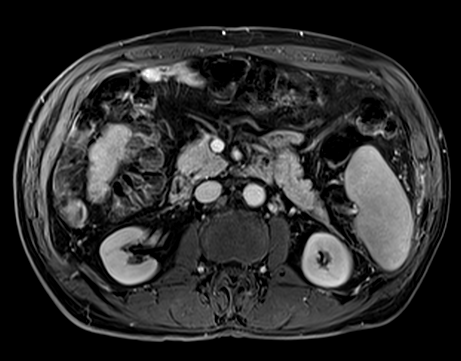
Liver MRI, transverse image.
Delayed phase T1 with fat suppression.
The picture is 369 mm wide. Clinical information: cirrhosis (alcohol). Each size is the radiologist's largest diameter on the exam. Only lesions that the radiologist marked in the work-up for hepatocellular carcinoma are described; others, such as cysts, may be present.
- Findings: A lesion of 23 mm in segment VI is seen. It washes out in the delayed phase. This slice passes off its center. An enhancing capsule in the delayed phase was recorded for this lesion.
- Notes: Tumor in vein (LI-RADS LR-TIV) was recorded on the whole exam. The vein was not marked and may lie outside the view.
- Impression: Recorded as hepatocellular carcinoma.